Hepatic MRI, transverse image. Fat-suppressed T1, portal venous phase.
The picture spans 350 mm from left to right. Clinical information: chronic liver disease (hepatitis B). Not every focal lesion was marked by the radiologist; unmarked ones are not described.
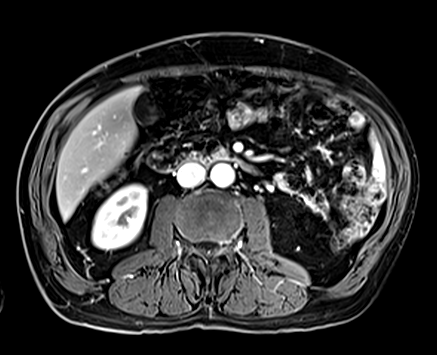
- Impression: This patient had no HCC.
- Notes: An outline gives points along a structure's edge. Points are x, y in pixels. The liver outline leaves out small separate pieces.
The liver's border passes through 138,87 140,88 141,93 135,98 131,106 131,120 137,126 135,139 126,151 123,159 114,166 112,170 97,177 88,186 83,194 82,200 74,208 74,211 65,219 59,202 57,180 59,178 59,170 63,156 72,141 78,126 93,109 110,97 124,90 130,90.